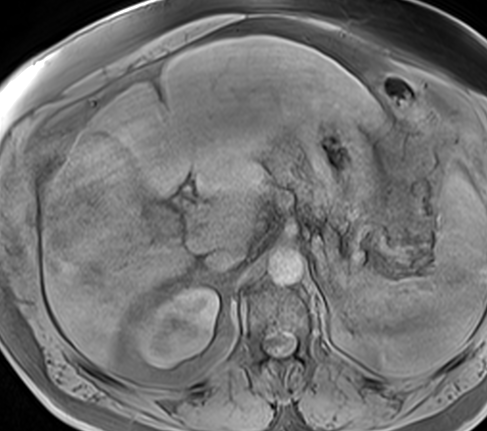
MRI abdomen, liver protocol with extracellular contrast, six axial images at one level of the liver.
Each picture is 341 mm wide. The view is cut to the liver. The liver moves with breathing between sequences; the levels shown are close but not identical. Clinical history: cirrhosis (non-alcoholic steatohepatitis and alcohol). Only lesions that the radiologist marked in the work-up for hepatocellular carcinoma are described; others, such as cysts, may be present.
Image 1: Unenhanced T1 fat-sat.
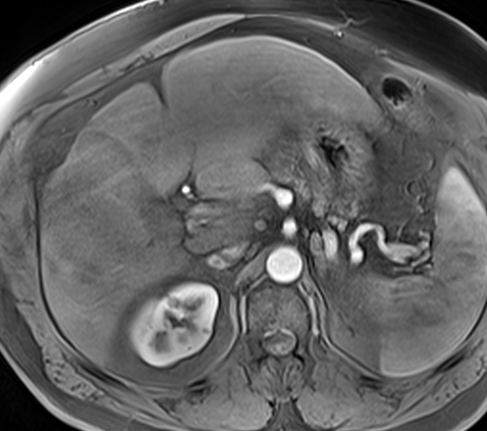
Image 2: T1 fat-sat after contrast, arterial phase.
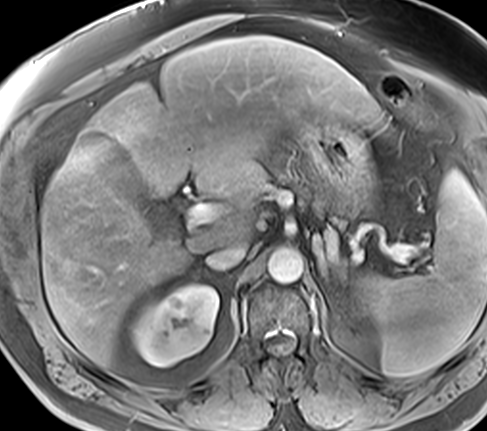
Image 3: T1 fat-sat after contrast, portal venous phase.
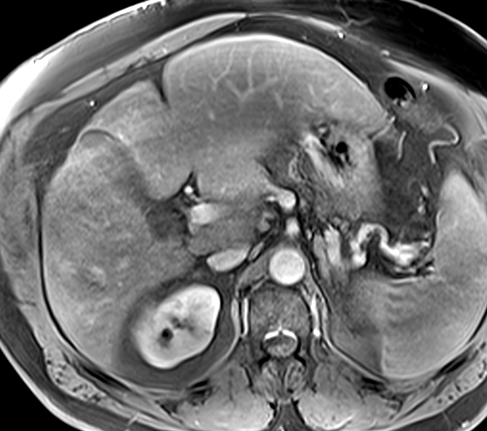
Image 4: Fat-suppressed T1, delayed phase.
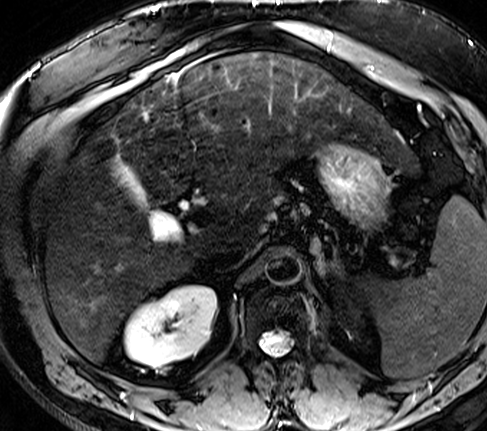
Image 5: T2 with incomplete fat suppression.
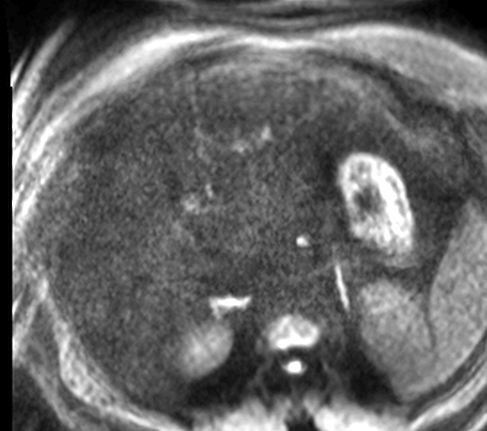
Image 6: DWI at high b-value (b = 600 s/mm²).
IMPRESSION: No hepatocellular carcinoma was diagnosed in this patient.